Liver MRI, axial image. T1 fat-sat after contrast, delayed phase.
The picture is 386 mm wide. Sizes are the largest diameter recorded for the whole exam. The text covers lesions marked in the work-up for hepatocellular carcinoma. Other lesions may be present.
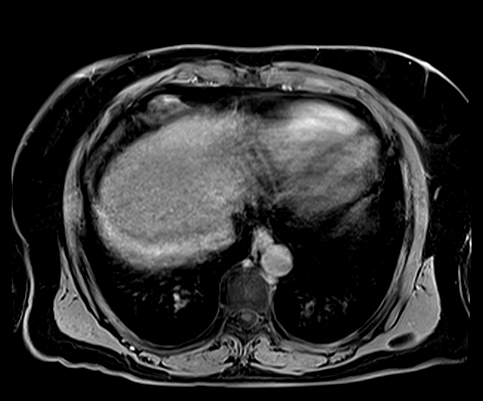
Impression: This patient had no HCC. Known cirrhosis.